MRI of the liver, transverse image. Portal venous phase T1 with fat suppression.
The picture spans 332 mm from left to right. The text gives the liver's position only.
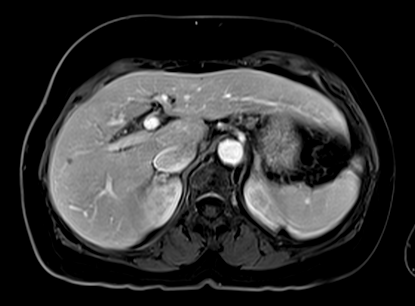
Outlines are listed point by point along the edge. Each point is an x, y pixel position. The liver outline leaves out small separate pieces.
The outline of the liver runs through 194,71 262,71 268,74 276,74 314,88 325,99 327,99 328,117 331,124 331,138 310,130 300,123 285,117 280,119 209,120 208,127 218,131 217,142 211,150 197,159 192,166 182,172 175,179 162,204 162,207 147,219 144,237 141,242 127,247 123,246 121,248 113,248 111,246 105,246 71,227 58,214 49,199 49,167 52,143 64,128 73,110 99,87 123,74.